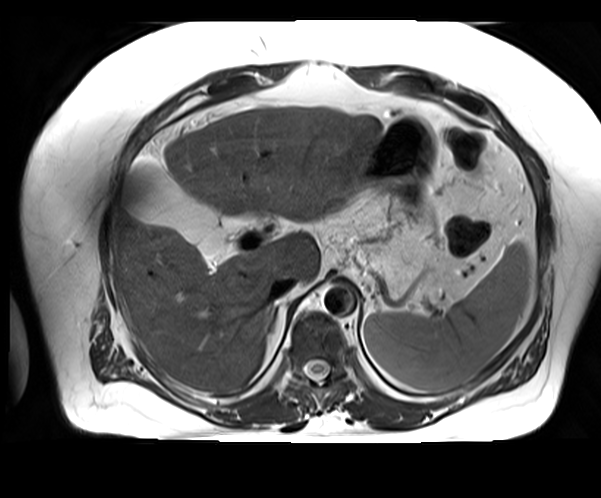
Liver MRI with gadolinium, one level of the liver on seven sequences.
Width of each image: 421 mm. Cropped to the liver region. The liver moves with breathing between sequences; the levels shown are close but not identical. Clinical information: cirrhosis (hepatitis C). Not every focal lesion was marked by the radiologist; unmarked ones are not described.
Image 1 of 7: T2, fat suppression incomplete.
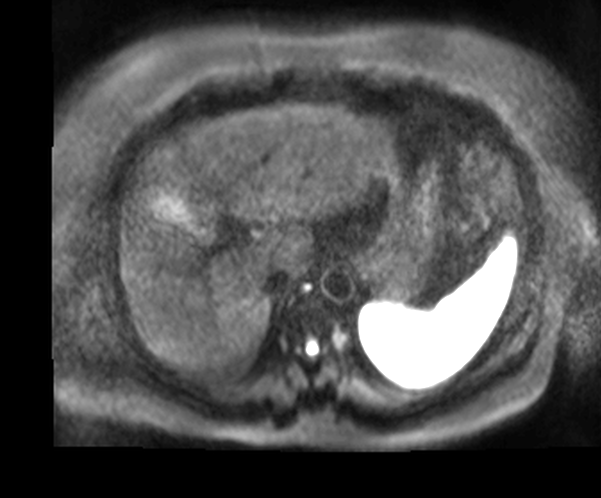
Image 2 of 7: Diffusion-weighted, high b-value, b600.
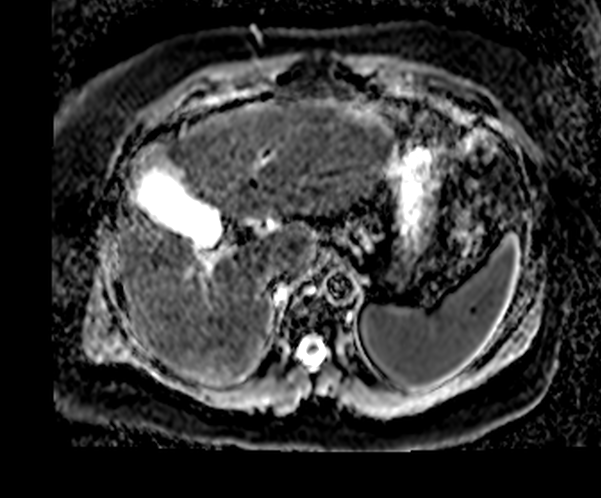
Image 3 of 7: Apparent diffusion coefficient map.
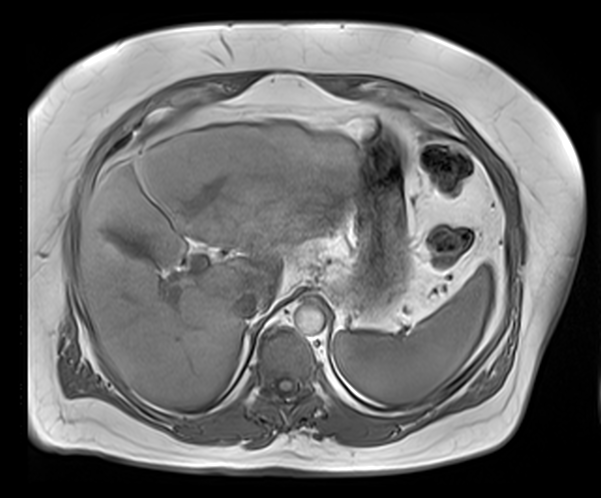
Image 4 of 7: Pre-contrast T1 with incomplete fat suppression.
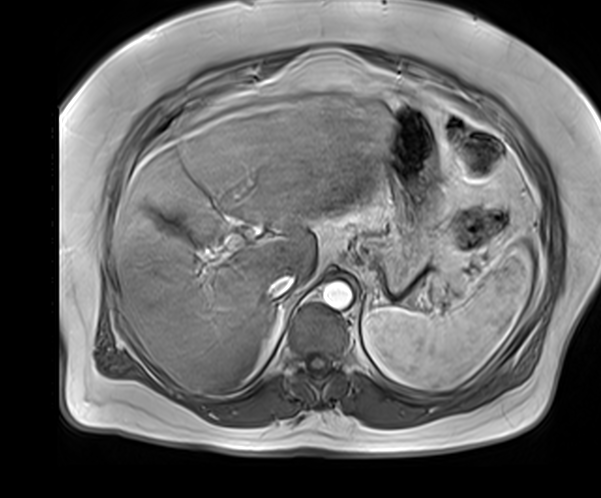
Image 5 of 7: Arterial phase T1, fat suppression incomplete.
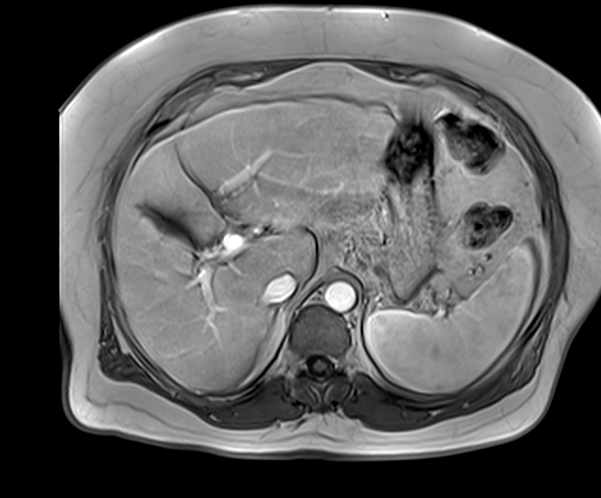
Image 6 of 7: Portal venous phase T1 with incomplete fat suppression.
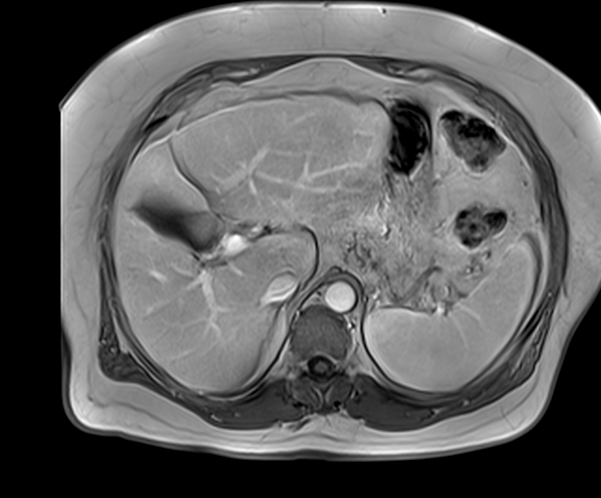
Image 7 of 7: Delayed phase T1, fat suppression incomplete.
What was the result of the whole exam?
This patient had no HCC.